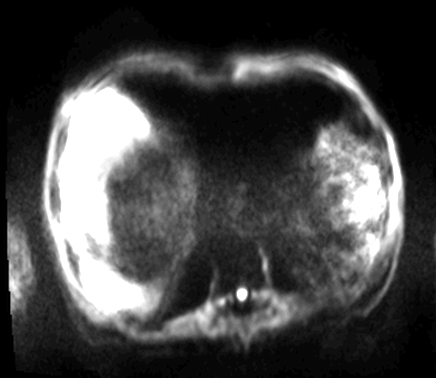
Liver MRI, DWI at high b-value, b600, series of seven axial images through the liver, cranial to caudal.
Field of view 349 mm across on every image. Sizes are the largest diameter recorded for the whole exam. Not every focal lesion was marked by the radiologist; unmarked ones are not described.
1.
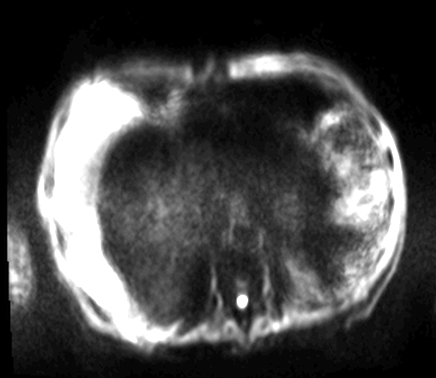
2.
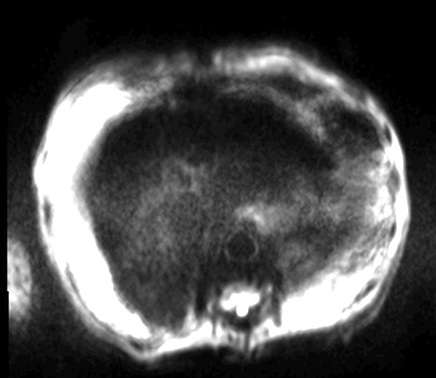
3.
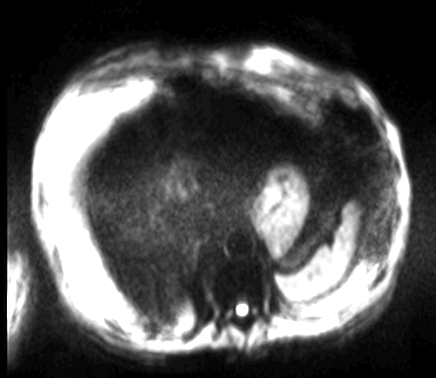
4.
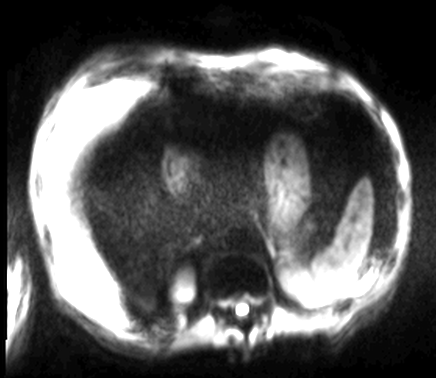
5.
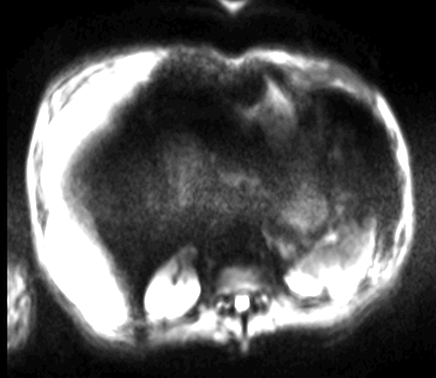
6.
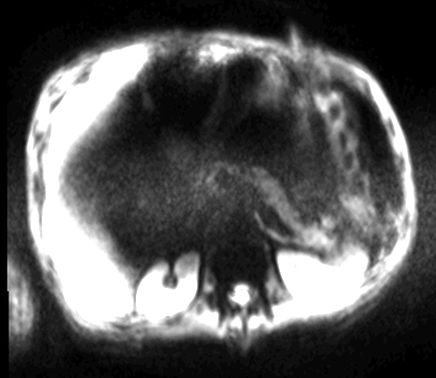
7.
- Impression: No HCC was found on this exam. Known cirrhosis.